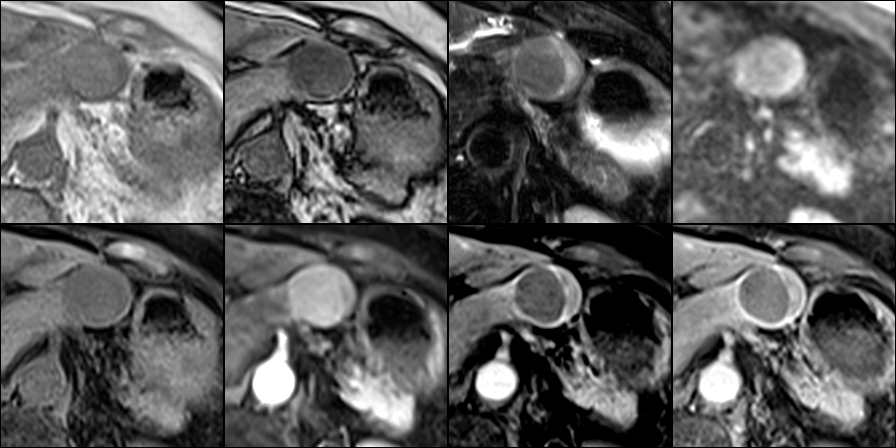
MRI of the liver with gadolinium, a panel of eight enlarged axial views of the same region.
Top row, left to right: in-phase T1; opposed-phase T1; fat-suppressed T2; high-b DWI. Bottom row: pre-contrast T1; arterial phase; portal venous phase; delayed phase.
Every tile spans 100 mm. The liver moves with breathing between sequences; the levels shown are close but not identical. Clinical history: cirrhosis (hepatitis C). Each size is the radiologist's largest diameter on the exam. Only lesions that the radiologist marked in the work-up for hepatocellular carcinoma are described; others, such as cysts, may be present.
FINDINGS: There is a 3.2 cm mass in the liver. It is slightly brighter than the liver on T2. It is brighter than the liver on high b-value diffusion. It is darker than the liver on pre-contrast T1. It enhances more than the liver in the arterial phase. It washes out in the portal venous phase and is bordered by an enhancing capsule. It washes out in the delayed phase. Signal loss on the opposed-phase image points to fat in the lesion.
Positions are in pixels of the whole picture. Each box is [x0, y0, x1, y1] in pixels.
Position of the mass on the fat-suppressed T2 tile: [512, 37, 583, 100].
Conclusion: Mass of 3.2 cm in the liver. Also recorded: fat in the lesion and necrosis. LR-5, definitely HCC. Tissue diagnosis: moderately differentiated HCC.